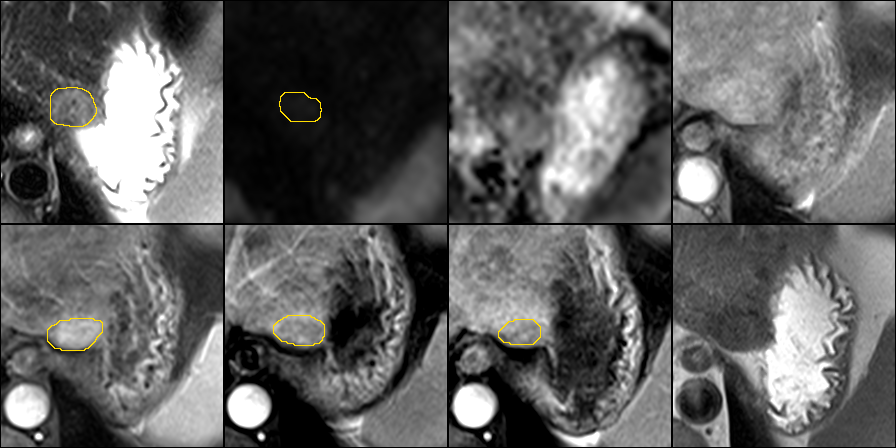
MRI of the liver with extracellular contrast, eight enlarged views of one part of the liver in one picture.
Top row, left to right: fat-suppressed T2; high-b DWI; ADC map; pre-contrast T1. Bottom row: arterial phase; portal venous phase; delayed phase; T2 HASTE.
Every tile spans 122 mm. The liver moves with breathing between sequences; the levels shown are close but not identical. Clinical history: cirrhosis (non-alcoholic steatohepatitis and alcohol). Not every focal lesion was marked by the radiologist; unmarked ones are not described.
A 28 mm segment 2 nodule is seen. It is hyperintense on T2. It is markedly hyperintense on high b-value diffusion. It shows arterial phase hyperenhancement. It is about isointense to the liver in the portal venous phase and has an enhancing capsule. It is darker than the liver in the delayed phase (washout). It has no correlate on pre-contrast T1.
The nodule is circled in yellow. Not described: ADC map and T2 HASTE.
Major features: arterial phase hyperenhancement, washout and an enhancing capsule. LI-RADS LR-5. Diagnosed as hepatocellular carcinoma on imaging.